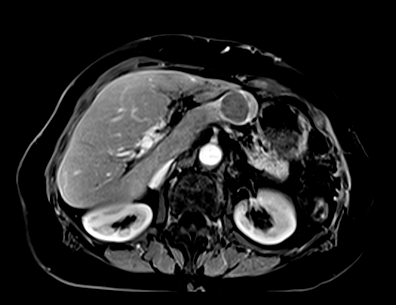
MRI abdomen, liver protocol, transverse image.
Fat-suppressed T1, portal venous phase.
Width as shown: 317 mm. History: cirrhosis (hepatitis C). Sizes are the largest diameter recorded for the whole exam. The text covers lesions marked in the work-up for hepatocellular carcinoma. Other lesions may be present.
This image shows a lesion of 32 mm in the liver. It shows washout in the portal venous phase and has an enhancing capsule.
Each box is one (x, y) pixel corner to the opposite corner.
The lesion lies within (220, 92) to (257, 123).